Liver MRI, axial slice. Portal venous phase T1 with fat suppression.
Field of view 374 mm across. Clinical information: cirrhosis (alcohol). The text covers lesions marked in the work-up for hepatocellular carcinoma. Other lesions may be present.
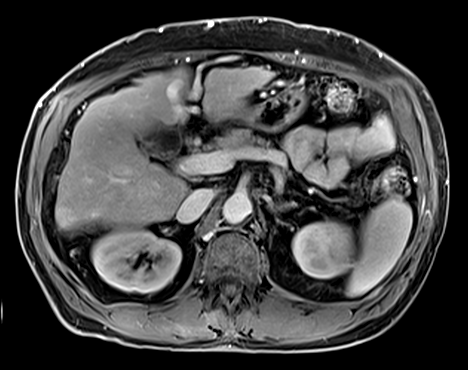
This image shows a 10 mm segment VI lesion. It remains hyperintense to the liver in the portal venous phase without washout and shows no capsule. This slice passes off its center.
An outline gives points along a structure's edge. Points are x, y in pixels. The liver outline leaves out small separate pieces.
Reading of the full exam: LI-RADS LR-2. Recorded as a hemangioma.
The liver's border passes through (182, 68) (184, 68) (188, 73) (187, 89) (185, 87) (185, 80) (175, 77) (167, 83) (162, 90) (165, 95) (166, 102) (171, 110) (171, 118) (169, 121) (157, 120) (147, 129) (138, 129) (132, 138) (135, 154) (142, 158) (146, 166) (157, 167) (184, 185) (185, 192) (178, 200) (174, 212) (169, 217) (157, 218) (155, 220) (147, 218) (145, 220) (123, 221) (121, 223) (105, 221) (103, 223) (77, 227) (74, 229) (65, 227) (59, 221) (60, 187) (74, 154) (75, 138) (77, 136) (78, 126) (89, 109) (101, 100) (118, 96) (127, 90) (132, 90) (148, 78) (160, 77) (163, 74) (169, 74). Another part of it: (255, 68) (261, 71) (270, 72) (271, 74) (263, 82) (253, 85) (234, 107) (219, 113) (209, 113) (207, 111) (207, 83) (210, 76) (215, 71) (250, 71). A separate part of the liver in this plane: (235, 132) (248, 132) (246, 135) (248, 143) (230, 145) (228, 147) (219, 143) (219, 139) (224, 139).